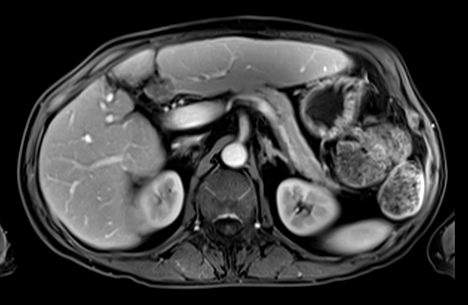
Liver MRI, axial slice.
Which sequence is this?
Portal venous phase T1 with fat suppression.
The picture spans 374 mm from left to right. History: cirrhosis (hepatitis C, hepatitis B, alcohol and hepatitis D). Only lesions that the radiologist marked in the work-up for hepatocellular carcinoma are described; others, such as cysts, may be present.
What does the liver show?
A lesion of 2.6 cm in segment 3 is seen. It is darker than the liver in the portal venous phase (washout). This slice passes off its center. The radiologist also recorded an enhancing capsule in the portal venous phase.